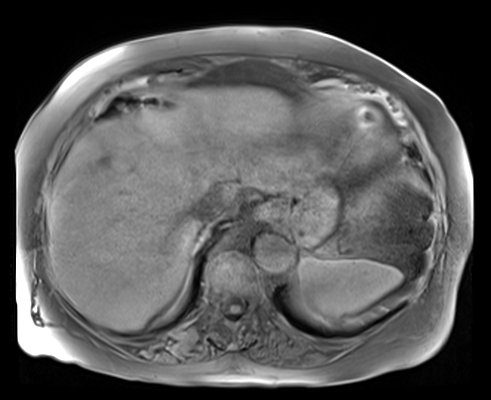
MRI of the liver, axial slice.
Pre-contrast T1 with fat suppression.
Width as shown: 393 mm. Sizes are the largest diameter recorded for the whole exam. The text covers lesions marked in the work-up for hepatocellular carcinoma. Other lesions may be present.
Description: There is a lesion of 57 mm in segment 8. It is about isointense to the liver on pre-contrast T1. It is cut away from its widest part here.
Conclusion: With all sequences, the radiologist's category is LI-RADS category LR-5 (definitely HCC). HCC by imaging criteria.